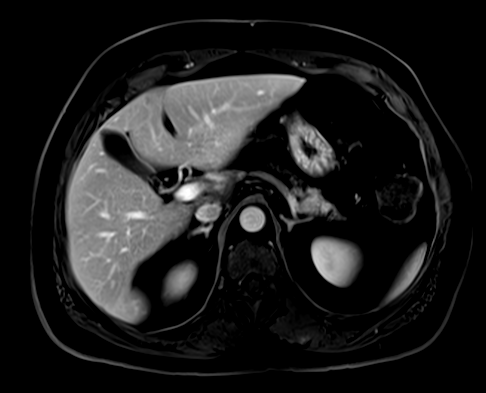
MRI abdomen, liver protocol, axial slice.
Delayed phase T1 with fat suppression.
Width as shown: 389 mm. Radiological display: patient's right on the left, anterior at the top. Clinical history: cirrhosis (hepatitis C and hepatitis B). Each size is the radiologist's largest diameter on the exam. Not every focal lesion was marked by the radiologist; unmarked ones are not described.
Description: This image shows a lesion of 50 mm in segments 6 and 7. It has nearly the same signal as the liver in the delayed phase. This slice passes off its center. An enhancing capsule in the delayed phase was recorded for this lesion.
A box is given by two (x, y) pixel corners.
Position of the lesion: (121, 294)-(150, 321).
Impression: With all sequences, the radiologist's category is LI-RADS category LR-5 (definitely HCC). Diagnosed as hepatocellular carcinoma on imaging.